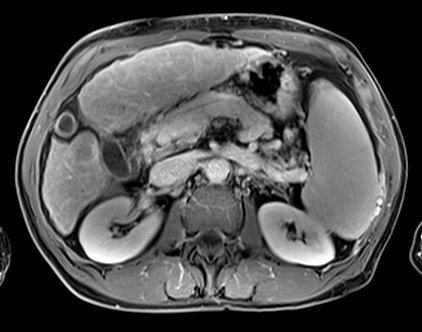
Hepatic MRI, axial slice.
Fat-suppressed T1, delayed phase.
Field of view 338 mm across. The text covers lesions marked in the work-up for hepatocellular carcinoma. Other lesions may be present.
A 29 mm segment 5 observation is seen. It washes out in the delayed phase. An enhancing capsule in the delayed phase was recorded for this lesion.